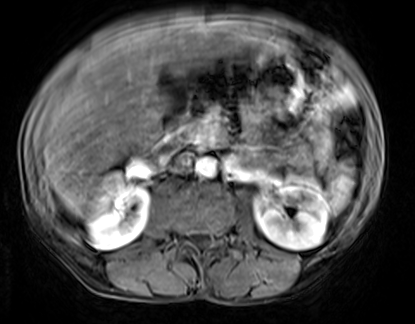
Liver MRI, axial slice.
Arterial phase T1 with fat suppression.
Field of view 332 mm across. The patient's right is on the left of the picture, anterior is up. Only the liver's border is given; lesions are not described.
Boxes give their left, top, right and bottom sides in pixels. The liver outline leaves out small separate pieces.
Bounding box of the liver: left=51, top=36, right=277, bottom=207.